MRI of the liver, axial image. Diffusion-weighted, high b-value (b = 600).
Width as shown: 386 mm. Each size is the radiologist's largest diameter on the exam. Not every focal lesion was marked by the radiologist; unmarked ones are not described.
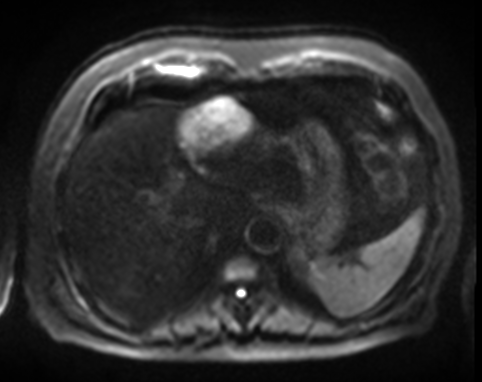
There is a lesion of 6.2 cm in segments II and III. It is much brighter than the liver on high b-value diffusion.
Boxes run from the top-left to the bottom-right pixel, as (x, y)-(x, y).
The lesion lies within (176, 97)-(251, 155). On the whole exam it was read as LR-5 (definitely HCC). Diagnosed as hepatocellular carcinoma on imaging.